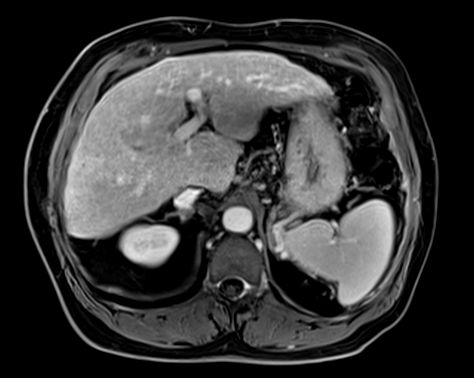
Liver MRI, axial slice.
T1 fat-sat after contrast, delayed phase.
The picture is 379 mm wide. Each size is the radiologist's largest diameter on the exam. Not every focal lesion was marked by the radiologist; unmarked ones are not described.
63 mm lesion in segments 5, 6, 7 and 8. It does not wash out in the delayed phase and shows no capsule. This slice passes off its center.
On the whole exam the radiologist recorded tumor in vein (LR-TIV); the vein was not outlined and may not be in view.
Tissue diagnosis: HCC.